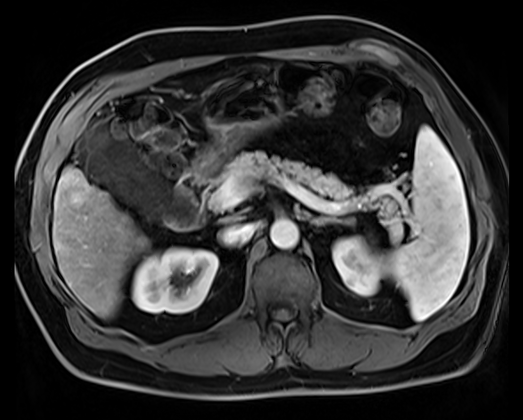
Hepatic MRI, axial image.
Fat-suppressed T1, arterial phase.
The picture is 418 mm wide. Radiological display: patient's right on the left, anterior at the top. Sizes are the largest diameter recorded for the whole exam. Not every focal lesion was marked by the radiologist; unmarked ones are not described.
FINDINGS: This image shows an 18 mm observation in segment V. It is brighter than the liver in the arterial phase. This slice passes off its center.
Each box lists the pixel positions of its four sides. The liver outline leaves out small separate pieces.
IMPRESSION: With all sequences, the radiologist's category is LI-RADS LR-4. The radiologist's working diagnosis was a dysplastic nodule.
Bounding box of the liver: left=57, top=173, right=130, bottom=311.